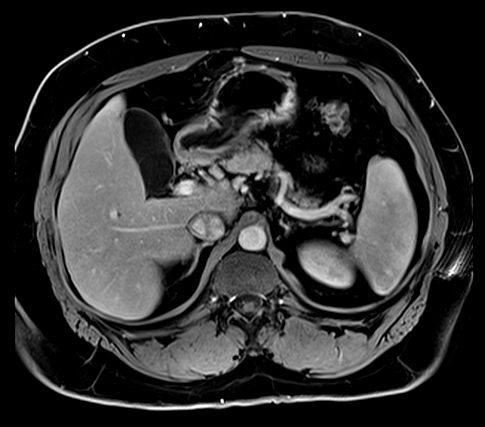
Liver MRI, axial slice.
Portal venous phase T1 with fat suppression.
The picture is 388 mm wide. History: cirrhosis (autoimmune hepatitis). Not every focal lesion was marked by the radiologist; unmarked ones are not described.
{"impression": "This patient had no HCC."}